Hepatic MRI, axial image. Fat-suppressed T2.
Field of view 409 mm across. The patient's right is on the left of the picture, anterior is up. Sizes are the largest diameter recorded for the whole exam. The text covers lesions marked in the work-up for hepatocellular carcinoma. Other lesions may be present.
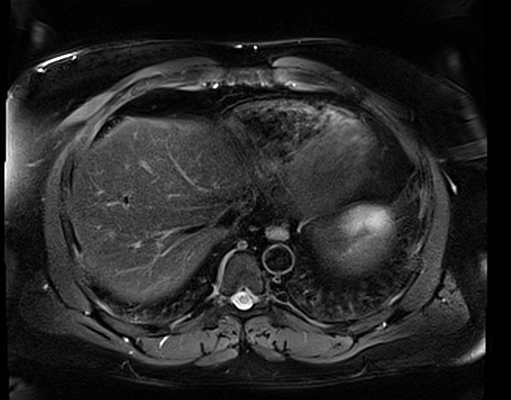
IMPRESSION: No hepatocellular carcinoma was diagnosed in this patient. Chronic liver disease without cirrhosis.
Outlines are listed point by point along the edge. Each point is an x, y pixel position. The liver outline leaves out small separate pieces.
The liver's border passes through 134,120 191,121 193,123 212,127 224,134 239,149 244,157 250,184 252,186 252,204 245,211 239,214 233,208 229,208 214,223 215,227 223,227 227,229 227,232 199,257 189,272 174,287 150,300 136,300 134,298 122,297 104,284 95,275 84,257 81,242 79,240 78,226 73,212 73,186 75,183 76,172 82,158 95,143 107,134.